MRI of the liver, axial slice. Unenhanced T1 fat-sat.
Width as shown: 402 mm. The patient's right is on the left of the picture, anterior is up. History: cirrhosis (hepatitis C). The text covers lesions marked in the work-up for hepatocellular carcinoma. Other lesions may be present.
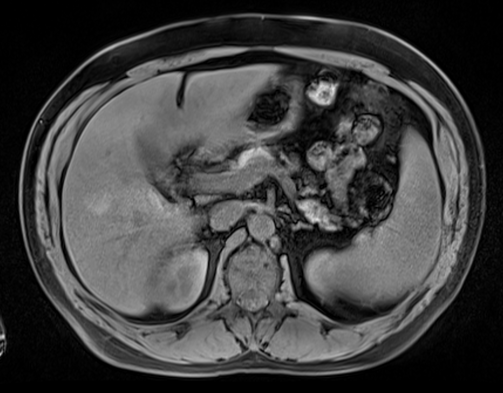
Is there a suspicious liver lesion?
A 24 mm segment 5 lesion is seen. It is slightly brighter than the liver on pre-contrast T1.
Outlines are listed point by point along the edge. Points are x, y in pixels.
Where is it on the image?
The outline of the lesion runs through (95, 189) (100, 189) (110, 194) (111, 205) (100, 215) (92, 214) (90, 208) (86, 205) (87, 194).
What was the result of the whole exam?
On the whole exam it was read as LR-3, intermediate probability of malignancy. Recorded as a presumed dysplastic nodule; not diagnosed as HCC.